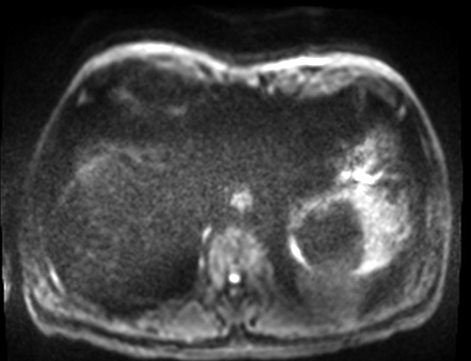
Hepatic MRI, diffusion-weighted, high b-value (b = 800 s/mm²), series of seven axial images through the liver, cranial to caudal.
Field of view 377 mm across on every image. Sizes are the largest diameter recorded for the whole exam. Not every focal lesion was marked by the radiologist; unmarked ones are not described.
(1/7)
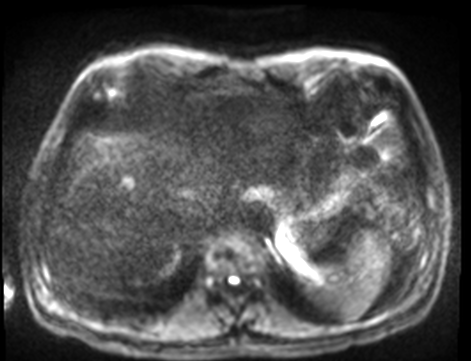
(2/7)
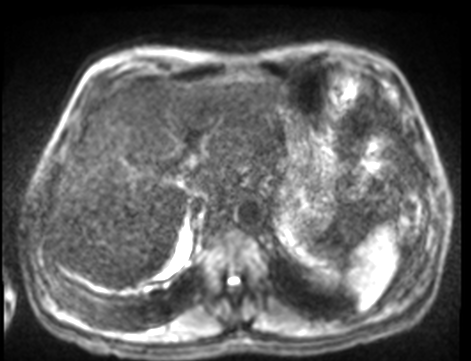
(3/7)
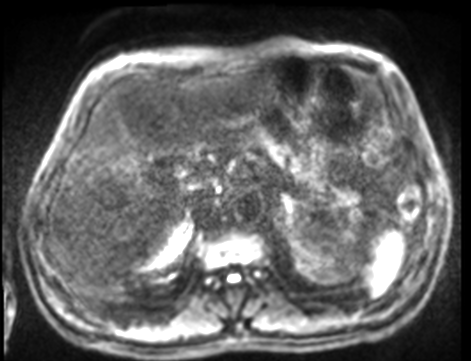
(4/7)
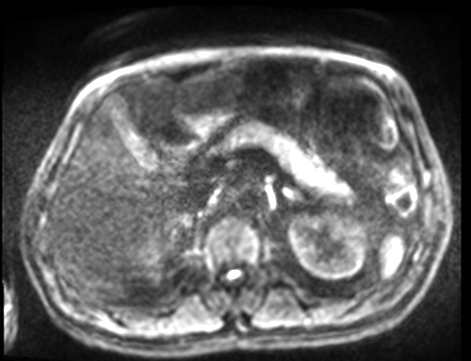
(5/7)
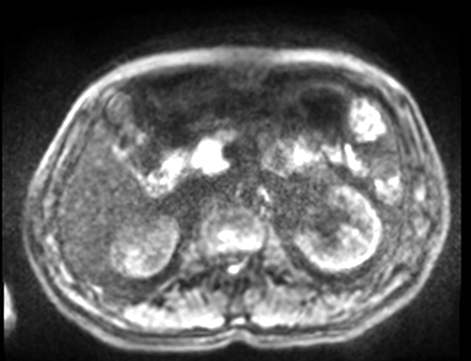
(6/7)
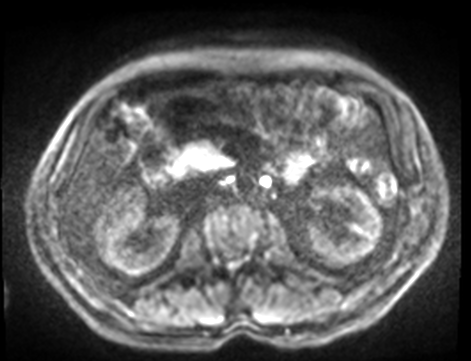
(7/7)
{"impression": "No hepatocellular carcinoma was diagnosed in this patient. Chronic liver disease without cirrhosis."}